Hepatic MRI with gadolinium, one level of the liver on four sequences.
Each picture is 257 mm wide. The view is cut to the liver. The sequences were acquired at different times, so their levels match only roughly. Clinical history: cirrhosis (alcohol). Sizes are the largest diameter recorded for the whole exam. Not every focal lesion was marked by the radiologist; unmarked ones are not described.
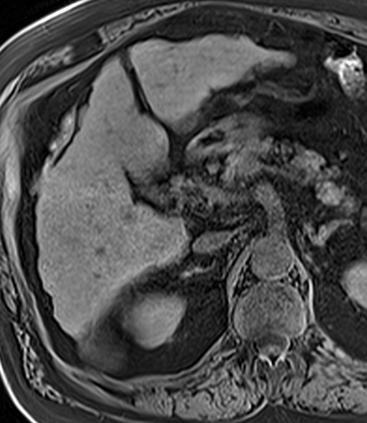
Image 1 of 4: Pre-contrast T1 with fat suppression.
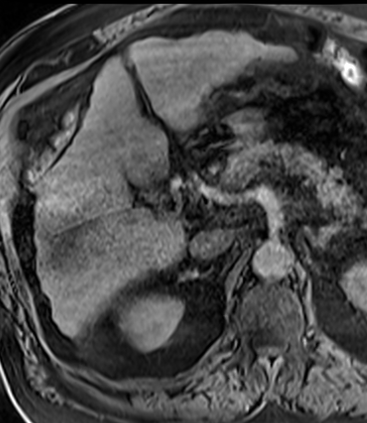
Image 2 of 4: Arterial phase T1 with fat suppression.
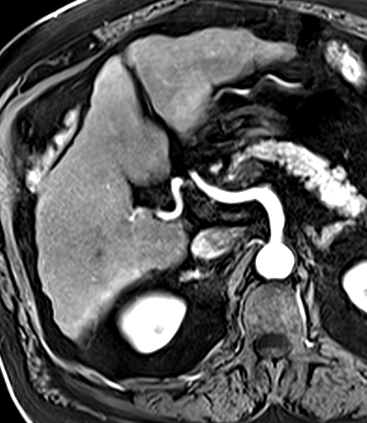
Image 3 of 4: Fat-suppressed T1, portal venous phase.
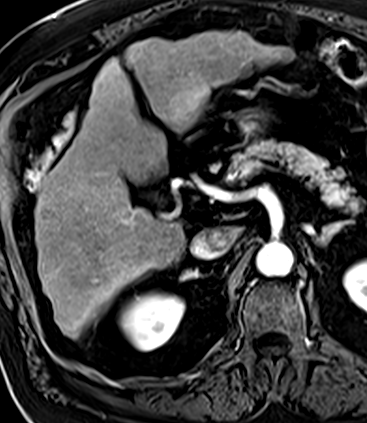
Image 4 of 4: Delayed phase T1 with fat suppression.
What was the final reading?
This patient had no HCC.